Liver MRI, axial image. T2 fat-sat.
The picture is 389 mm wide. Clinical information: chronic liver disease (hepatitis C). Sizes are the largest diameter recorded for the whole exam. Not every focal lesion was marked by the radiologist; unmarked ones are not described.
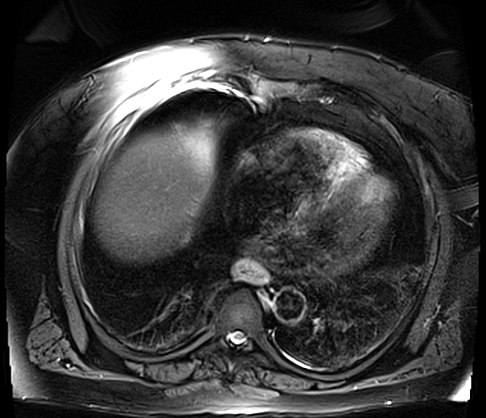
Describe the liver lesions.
No hepatocellular carcinoma was diagnosed in this patient.
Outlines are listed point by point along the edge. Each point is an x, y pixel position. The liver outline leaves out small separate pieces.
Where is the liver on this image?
The outline of the liver runs through 199,133 208,133 214,136 211,175 205,193 199,203 193,225 184,240 170,251 166,251 150,258 124,258 115,254 107,248 96,230 96,208 113,171 125,156 150,142 165,138 191,136.